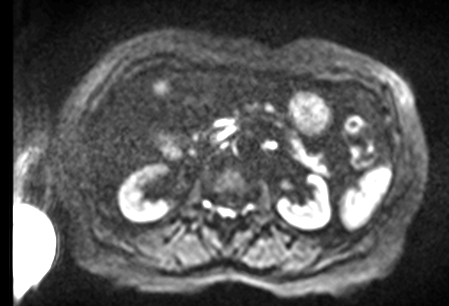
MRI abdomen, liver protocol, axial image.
DWI at high b-value (b = 800).
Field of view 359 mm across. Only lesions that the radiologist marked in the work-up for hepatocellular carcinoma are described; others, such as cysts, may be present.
This image shows an observation of 14 mm in segment IV. It is much brighter than the liver on high b-value diffusion.
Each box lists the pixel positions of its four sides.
Position of the observation: left=155, top=81, right=165, bottom=93. Reading of the full exam: LI-RADS category LR-5 (definitely HCC). Biopsy showed well differentiated hepatocellular carcinoma.